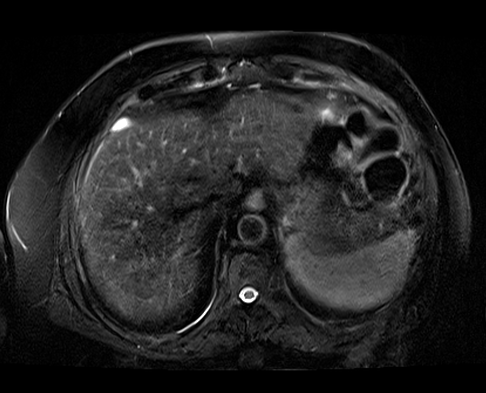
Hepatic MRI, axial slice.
T2 fat-sat.
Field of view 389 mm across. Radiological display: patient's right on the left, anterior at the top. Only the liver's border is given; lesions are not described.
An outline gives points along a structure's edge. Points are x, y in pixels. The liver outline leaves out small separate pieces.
The liver's border passes through 253,95 286,96 309,108 312,114 312,127 292,173 286,177 279,176 268,169 256,157 246,155 239,155 235,157 229,163 228,170 230,176 237,182 238,190 211,190 207,194 207,200 213,208 210,216 205,221 196,237 194,245 194,286 189,297 179,306 151,315 131,314 116,307 105,298 96,286 90,272 87,260 85,236 83,234 83,205 85,202 85,193 94,165 101,150 113,135 124,129 143,123 162,120 179,113 187,113 202,123 210,122 220,117 238,100.